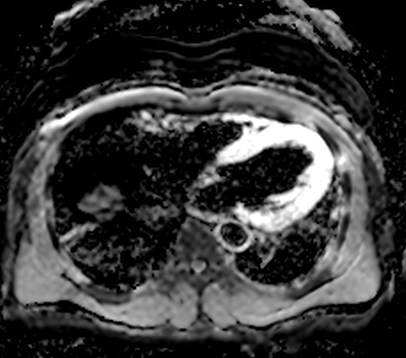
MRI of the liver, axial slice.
ADC map.
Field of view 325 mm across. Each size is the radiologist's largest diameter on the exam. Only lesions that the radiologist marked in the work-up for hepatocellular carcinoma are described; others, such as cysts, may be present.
Summary: No hepatocellular carcinoma was diagnosed in this patient. The liver is cirrhotic.